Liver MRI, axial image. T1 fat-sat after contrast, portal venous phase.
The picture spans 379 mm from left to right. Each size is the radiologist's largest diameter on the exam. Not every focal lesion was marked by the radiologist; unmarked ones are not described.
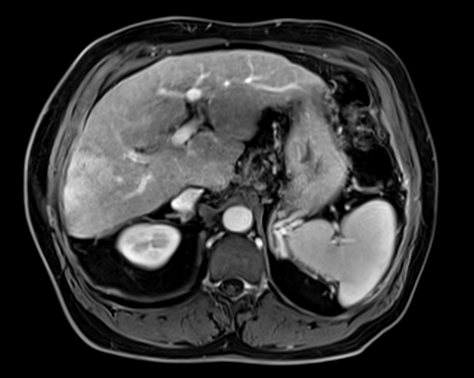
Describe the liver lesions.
A mass of 63 mm in segments 5, 6, 7 and 8 is seen. It remains hyperintense to the liver in the portal venous phase without washout and has no enhancing capsule.
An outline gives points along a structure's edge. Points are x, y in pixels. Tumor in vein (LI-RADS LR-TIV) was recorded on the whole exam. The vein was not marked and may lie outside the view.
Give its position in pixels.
The outline of the mass runs through (76, 154) (107, 159) (110, 163) (110, 171) (114, 180) (103, 186) (94, 195) (81, 199) (68, 208) (65, 205) (65, 193) (68, 187) (68, 173).
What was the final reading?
Biopsy: hepatocellular carcinoma.